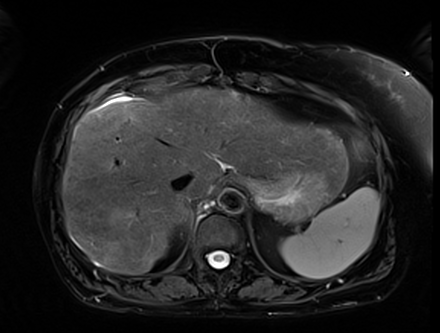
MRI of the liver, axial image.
T2 fat-sat.
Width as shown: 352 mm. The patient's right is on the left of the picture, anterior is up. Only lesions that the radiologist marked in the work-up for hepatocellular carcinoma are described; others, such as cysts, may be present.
This image shows a 3.0 cm segment 7 lesion. It is slightly brighter than the liver on T2. It is cut away from its widest part here.
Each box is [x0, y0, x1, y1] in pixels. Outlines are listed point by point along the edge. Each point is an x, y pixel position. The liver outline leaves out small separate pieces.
The lesion lies within [107, 241, 118, 254].
The outline of the liver runs through 199,90 226,90 287,121 329,131 341,144 345,159 344,180 333,193 328,173 324,168 316,165 296,165 266,172 246,170 229,165 220,170 217,176 206,184 198,194 187,196 188,194 185,193 183,195 181,202 185,209 185,216 179,223 170,228 167,234 167,249 162,249 156,257 152,258 139,271 122,271 112,268 96,258 83,240 71,231 69,226 66,205 70,161 81,127 99,109 114,102 134,102 138,104 161,102 173,96.